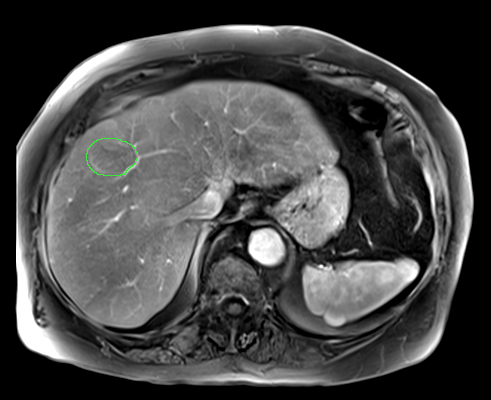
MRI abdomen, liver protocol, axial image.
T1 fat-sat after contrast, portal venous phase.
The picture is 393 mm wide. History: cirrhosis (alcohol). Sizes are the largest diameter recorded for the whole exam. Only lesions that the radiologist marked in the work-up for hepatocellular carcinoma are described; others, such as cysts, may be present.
There is a 57 mm mass in segment 8. It is partly darker than the liver in the portal venous phase (subtle washout). This slice passes off its center. The radiologist also recorded an enhancing capsule in the portal venous phase.
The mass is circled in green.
With all sequences, the radiologist's category is LR-5 (definitely HCC). HCC by imaging criteria.